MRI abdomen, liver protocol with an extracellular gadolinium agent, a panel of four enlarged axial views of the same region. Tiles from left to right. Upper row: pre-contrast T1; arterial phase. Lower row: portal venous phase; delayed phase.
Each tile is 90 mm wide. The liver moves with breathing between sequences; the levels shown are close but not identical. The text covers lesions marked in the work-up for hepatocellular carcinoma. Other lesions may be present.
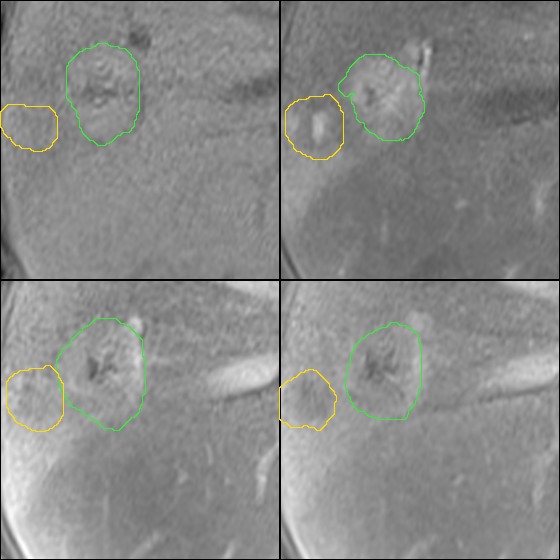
Findings: There is a mass of 3.7 cm in segment VIII. It is about isointense to the liver on pre-contrast T1. It shows arterial phase hyperenhancement. It is about isointense to the liver in the portal venous phase. It shows subtle washout in the delayed phase and has an enhancing capsule.
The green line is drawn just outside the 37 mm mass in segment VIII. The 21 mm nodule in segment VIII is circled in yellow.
Impression: 3.7 cm segment VIII mass. Major features: arterial phase hyperenhancement, washout and an enhancing capsule. LI-RADS category LR-5 (definitely HCC). Biopsy showed moderately differentiated hepatocellular carcinoma. Another marked finding is a 2.1 cm segment VIII nodule (LR-5, HCC by imaging).